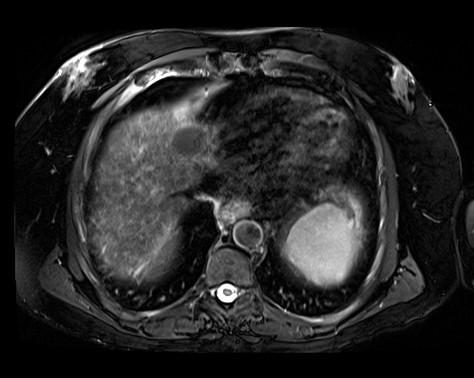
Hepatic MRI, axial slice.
T2 fat-sat.
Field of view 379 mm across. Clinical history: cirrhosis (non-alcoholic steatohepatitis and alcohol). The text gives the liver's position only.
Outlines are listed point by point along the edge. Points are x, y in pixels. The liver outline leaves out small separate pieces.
Liver outline: (156, 108) (179, 109) (187, 112) (191, 111) (193, 120) (197, 126) (199, 168) (195, 184) (186, 195) (184, 206) (178, 210) (171, 219) (158, 252) (147, 265) (141, 268) (121, 268) (116, 266) (104, 254) (95, 236) (95, 208) (97, 205) (99, 168) (102, 164) (103, 153) (109, 144) (112, 133) (135, 117).